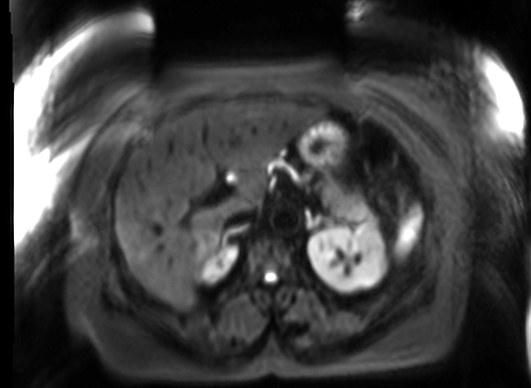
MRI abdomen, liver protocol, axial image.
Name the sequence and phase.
Diffusion-weighted, high b-value (b = 600).
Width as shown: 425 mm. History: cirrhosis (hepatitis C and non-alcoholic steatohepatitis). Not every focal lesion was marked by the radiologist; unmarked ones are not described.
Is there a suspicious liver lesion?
There is a 30 mm mass in segment VII. It is hyperintense on high b-value diffusion. This slice passes off its center.